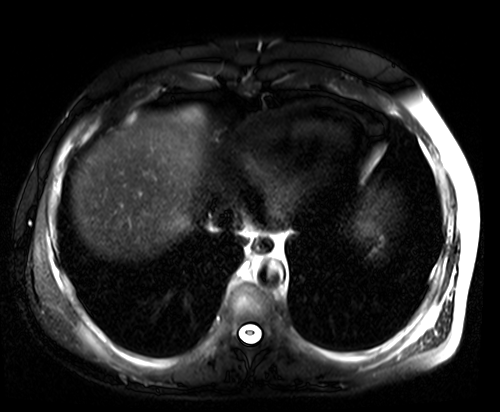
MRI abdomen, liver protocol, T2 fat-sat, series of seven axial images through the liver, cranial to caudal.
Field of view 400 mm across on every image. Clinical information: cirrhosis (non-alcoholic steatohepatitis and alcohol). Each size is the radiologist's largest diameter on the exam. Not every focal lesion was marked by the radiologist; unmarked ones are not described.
1.
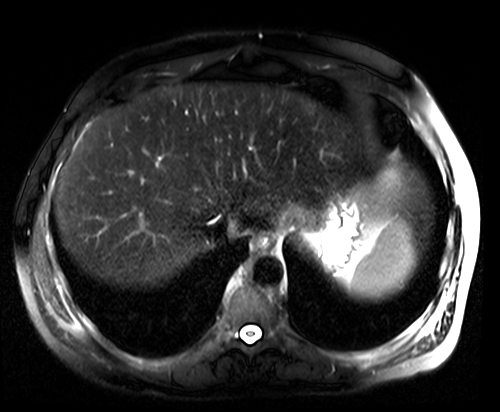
2. A nodule of 28 mm in segment II is brighter than the liver on T2.
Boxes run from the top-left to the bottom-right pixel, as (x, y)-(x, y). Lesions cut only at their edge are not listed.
Position of the nodule in segment II: (280, 206)-(315, 230).
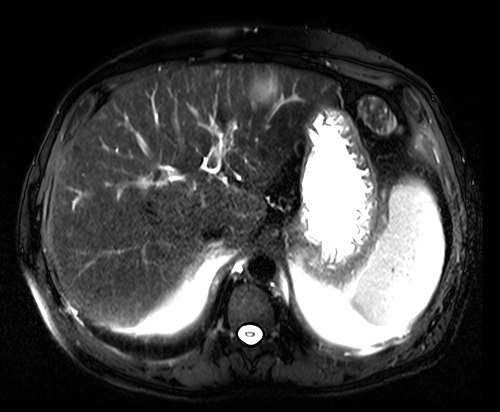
3.
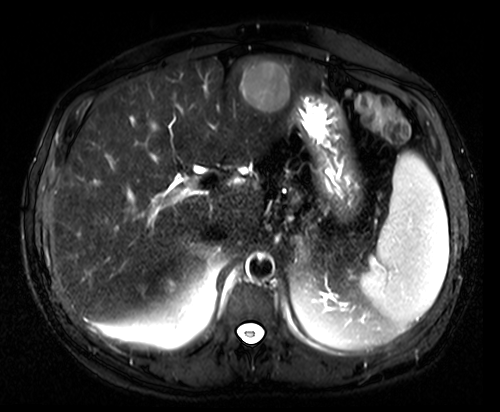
4. A mass of 42 mm in segment III is brighter than the liver on T2. Bounding box of the mass in segment III: (244, 63)-(288, 110).
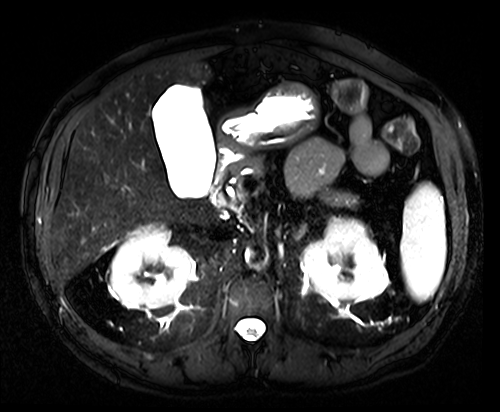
5.
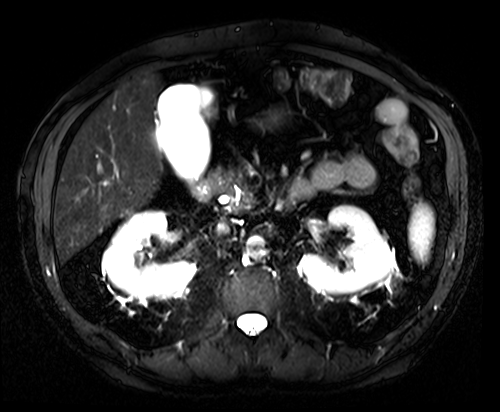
6.
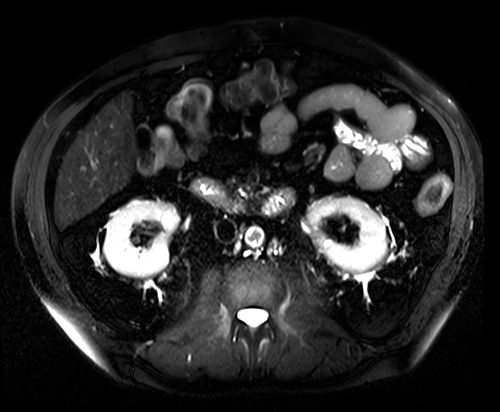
7.
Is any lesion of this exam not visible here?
The 17 mm nodule in segment VIII is not visible on T2.
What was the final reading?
Three lesions marked on this exam: 42 mm segment III mass, LR-5, HCC by imaging; nodule of 28 mm in segment II, LR-5, HCC by imaging; 17 mm segment VIII nodule, LR-3, presumed dysplastic nodule. Recorded pattern: multiple tumors; Barcelona criteria: beyond early stage. The radiologist recorded mild cirrhotic distortion.